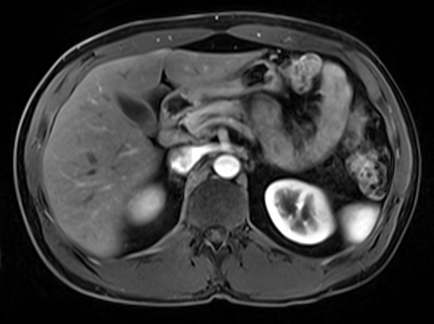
Hepatic MRI, axial slice.
Arterial phase T1 with fat suppression.
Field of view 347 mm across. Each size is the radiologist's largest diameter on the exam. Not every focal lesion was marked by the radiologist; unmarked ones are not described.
- Impression: This patient had no HCC. Chronic liver disease without cirrhosis.
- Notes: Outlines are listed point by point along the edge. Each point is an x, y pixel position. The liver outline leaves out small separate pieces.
The liver's border passes through (161, 51) (184, 51) (219, 56) (245, 55) (256, 52) (257, 54) (250, 61) (240, 66) (223, 79) (215, 82) (178, 82) (174, 80) (164, 66) (159, 70) (158, 77) (154, 84) (142, 95) (131, 95) (121, 90) (117, 90) (115, 92) (114, 101) (119, 114) (134, 129) (140, 132) (158, 152) (158, 160) (150, 173) (126, 196) (119, 215) (117, 246) (116, 249) (109, 254) (93, 249) (77, 239) (69, 232) (58, 215) (48, 192) (48, 184) (45, 174) (48, 147) (54, 137) (54, 130) (61, 109) (93, 71) (105, 64) (132, 58) (141, 58).